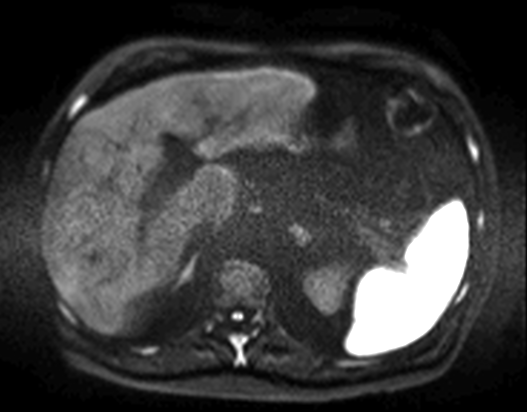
MRI of the liver, axial slice.
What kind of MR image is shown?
Diffusion-weighted, high b-value (b = 800 s/mm²).
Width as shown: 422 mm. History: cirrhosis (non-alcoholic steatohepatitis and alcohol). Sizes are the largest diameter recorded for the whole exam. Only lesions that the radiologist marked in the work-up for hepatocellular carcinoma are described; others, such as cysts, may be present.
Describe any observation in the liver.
No hepatocellular carcinoma was diagnosed in this patient.